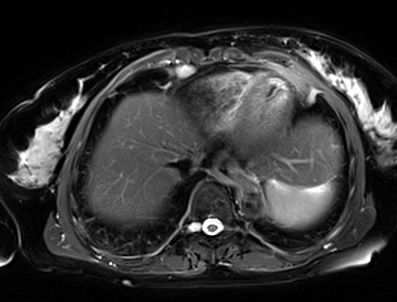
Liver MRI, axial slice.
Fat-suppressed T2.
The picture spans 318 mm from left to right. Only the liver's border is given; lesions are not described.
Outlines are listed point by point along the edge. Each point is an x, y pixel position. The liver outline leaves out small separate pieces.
The outline of the liver runs through 145,96 159,96 177,103 192,124 198,144 195,151 187,158 167,161 163,165 164,168 175,170 178,178 169,187 161,208 146,222 137,223 135,225 108,222 97,213 92,206 91,199 89,197 89,188 91,186 91,165 108,130 111,127 115,115 124,101 131,98 143,98. A separate part of the liver in this plane: 308,119 318,119 321,121 331,131 337,143 338,165 327,178 312,184 298,185 285,181 277,176 266,176 262,178 256,170 251,170 263,162 298,124.